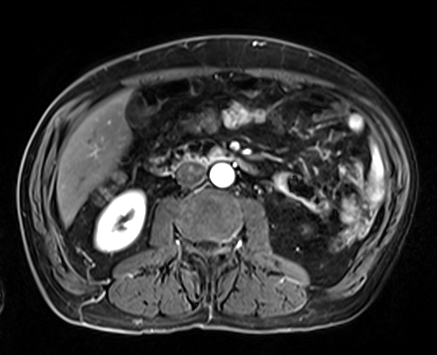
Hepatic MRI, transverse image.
Fat-suppressed T1, arterial phase.
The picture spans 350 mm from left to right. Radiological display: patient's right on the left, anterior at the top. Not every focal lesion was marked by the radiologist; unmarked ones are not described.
No hepatocellular carcinoma was diagnosed in this patient. No cirrhosis was recorded.
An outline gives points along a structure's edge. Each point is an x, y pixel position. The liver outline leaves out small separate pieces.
Liver outline: 131,89 132,90 123,111 124,120 130,130 129,143 109,172 87,193 78,211 72,216 66,225 64,215 59,206 58,175 63,164 67,147 82,126 95,113 119,95.